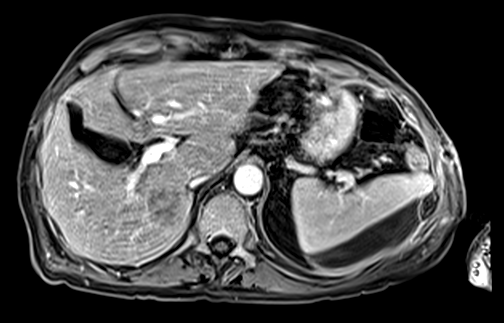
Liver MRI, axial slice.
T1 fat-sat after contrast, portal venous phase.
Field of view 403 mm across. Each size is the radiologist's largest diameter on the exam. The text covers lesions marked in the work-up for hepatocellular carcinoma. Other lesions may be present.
FINDINGS: This image shows a mass of 3.5 cm in segment 7. It shows washout in the portal venous phase and is bordered by an enhancing capsule.
Conclusion: On the whole exam it was read as LI-RADS LR-5. Tissue diagnosis: well differentiated HCC.